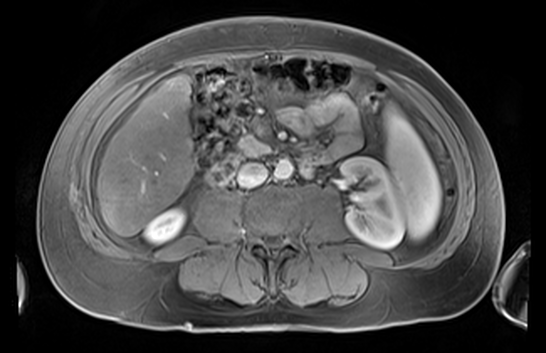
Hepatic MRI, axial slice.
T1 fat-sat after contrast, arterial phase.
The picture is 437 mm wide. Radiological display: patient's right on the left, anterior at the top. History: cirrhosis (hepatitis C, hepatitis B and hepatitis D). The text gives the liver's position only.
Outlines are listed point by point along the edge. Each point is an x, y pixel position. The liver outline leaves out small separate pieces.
The liver's border passes through 183,71 187,74 187,78 191,84 191,108 192,121 194,123 194,162 184,187 180,191 175,202 165,211 155,216 147,226 133,238 124,239 114,232 113,226 104,210 99,205 97,197 99,164 101,162 103,151 123,126 139,97 147,89 169,77 174,77.